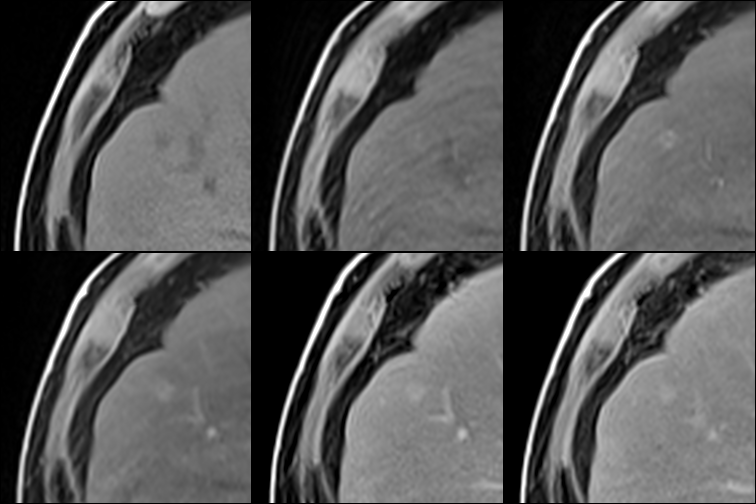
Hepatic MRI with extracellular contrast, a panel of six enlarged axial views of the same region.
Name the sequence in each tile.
Top row, left to right: pre-contrast T1; first of three arterial acquisitions; arterial phase, second of three in one breath-hold. Bottom row: arterial phase, third of three in one breath-hold; portal venous phase; delayed phase.
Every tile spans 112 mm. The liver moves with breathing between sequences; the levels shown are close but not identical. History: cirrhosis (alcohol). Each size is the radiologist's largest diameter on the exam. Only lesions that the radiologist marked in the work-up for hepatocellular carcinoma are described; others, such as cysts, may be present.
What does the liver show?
This image shows a 12 mm observation in segment VIII. It has low signal on pre-contrast T1. It is brighter than the liver in the arterial phase. It shows no washout in the portal venous phase and has no enhancing capsule. It shows no washout in the delayed phase.
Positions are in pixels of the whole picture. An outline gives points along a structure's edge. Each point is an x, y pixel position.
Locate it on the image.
On the pre-contrast T1 tile, the outline of the observation runs through (160, 132) (171, 133) (168, 147) (156, 147) (156, 133).
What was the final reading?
12 mm segment VIII observation. LR-2 (probably benign). Recorded as a hemangioma.